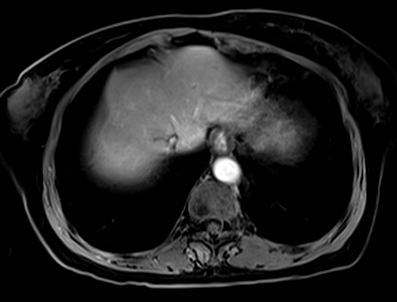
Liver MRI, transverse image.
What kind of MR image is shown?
T1 fat-sat after contrast, portal venous phase.
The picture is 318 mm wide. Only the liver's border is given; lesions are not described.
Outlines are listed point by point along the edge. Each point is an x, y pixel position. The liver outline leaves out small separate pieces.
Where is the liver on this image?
The liver's border passes through (190, 47) (200, 47) (211, 50) (227, 62) (258, 69) (269, 123) (211, 123) (205, 129) (200, 141) (192, 148) (185, 150) (179, 150) (176, 148) (176, 144) (179, 139) (177, 134) (163, 135) (161, 139) (162, 144) (168, 151) (168, 154) (160, 161) (157, 168) (148, 177) (135, 183) (128, 184) (112, 184) (103, 180) (94, 171) (92, 171) (87, 163) (86, 146) (93, 119) (102, 104) (112, 75) (118, 68) (128, 63) (149, 61) (157, 62) (159, 55) (188, 49).